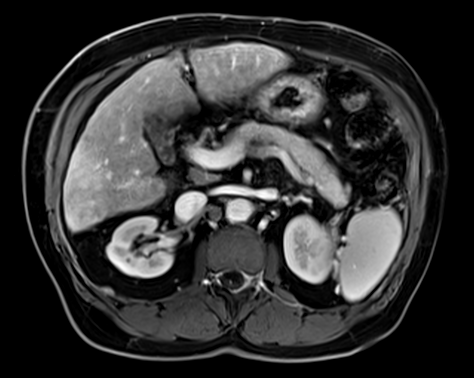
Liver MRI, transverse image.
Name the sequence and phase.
T1 fat-sat after contrast, portal venous phase.
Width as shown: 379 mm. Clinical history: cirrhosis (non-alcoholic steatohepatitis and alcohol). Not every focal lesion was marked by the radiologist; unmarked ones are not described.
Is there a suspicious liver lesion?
A 6.3 cm mass in segments 5, 6, 7 and 8 is seen. It remains hyperintense to the liver in the portal venous phase without washout and shows no capsule. It is cut away from its widest part here.
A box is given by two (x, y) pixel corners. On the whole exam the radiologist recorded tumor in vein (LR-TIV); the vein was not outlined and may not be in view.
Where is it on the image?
The mass lies within (66, 156)-(103, 192).
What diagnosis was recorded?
Tissue diagnosis: HCC.